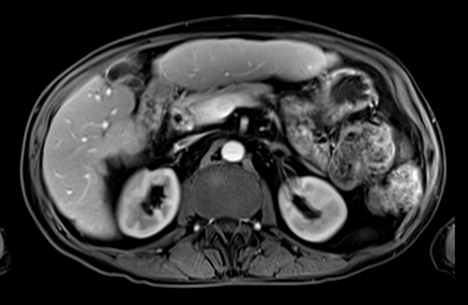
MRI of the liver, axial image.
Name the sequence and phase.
Portal venous phase T1 with fat suppression.
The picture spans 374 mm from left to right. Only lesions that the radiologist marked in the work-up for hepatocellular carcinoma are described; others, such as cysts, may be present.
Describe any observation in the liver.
This image shows a lesion of 26 mm in segment 3. It shows washout in the portal venous phase. The radiologist also recorded an enhancing capsule in the portal venous phase.
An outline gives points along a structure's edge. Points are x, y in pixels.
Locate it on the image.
Outline of the lesion: (157, 74) (166, 74) (172, 81) (174, 93) (168, 101) (156, 101) (146, 91) (148, 81).